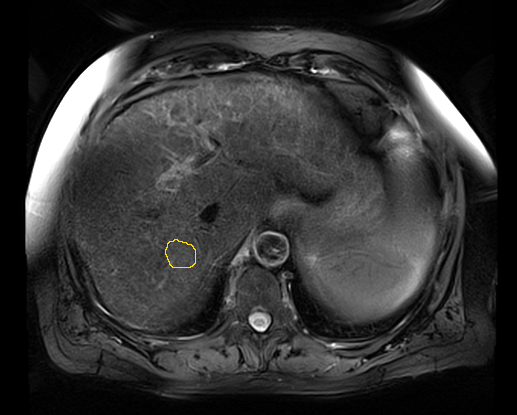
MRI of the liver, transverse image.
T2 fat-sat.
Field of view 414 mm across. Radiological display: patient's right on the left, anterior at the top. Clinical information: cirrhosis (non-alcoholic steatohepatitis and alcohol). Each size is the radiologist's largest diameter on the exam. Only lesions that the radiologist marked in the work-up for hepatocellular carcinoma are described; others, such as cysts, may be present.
- Findings: This image shows a nodule of 2.8 cm in segment 7. It is mildly hyperintense on T2.
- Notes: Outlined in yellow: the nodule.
- Impression: With all sequences, the radiologist's category is LI-RADS LR-5. Biopsy showed well differentiated hepatocellular carcinoma.